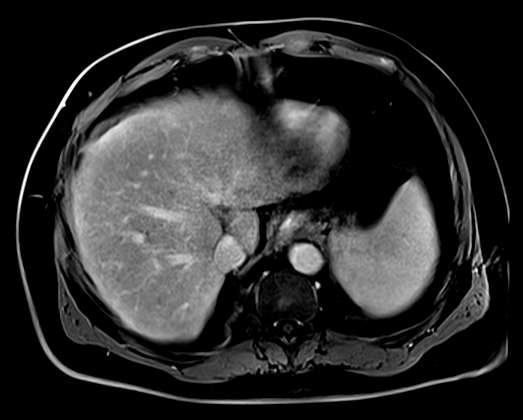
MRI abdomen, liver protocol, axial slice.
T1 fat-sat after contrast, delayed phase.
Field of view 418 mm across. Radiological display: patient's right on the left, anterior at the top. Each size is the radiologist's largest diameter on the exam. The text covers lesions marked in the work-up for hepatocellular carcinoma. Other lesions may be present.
This image shows a lesion in segment II. It shows no washout in the delayed phase and has no enhancing capsule. This slice passes off its center. With all sequences, the radiologist's category is LR-4 (probably HCC). Recorded as a presumed dysplastic nodule; not diagnosed as HCC.